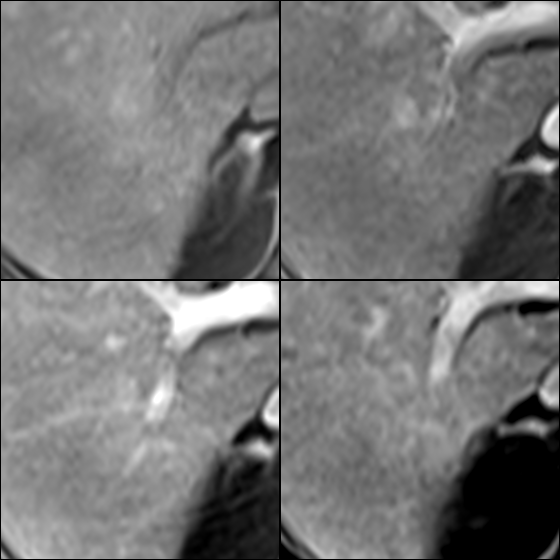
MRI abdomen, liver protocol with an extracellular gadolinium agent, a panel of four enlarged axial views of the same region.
Tiles from left to right. Upper row: pre-contrast T1; arterial phase. Lower row: portal venous phase; delayed phase.
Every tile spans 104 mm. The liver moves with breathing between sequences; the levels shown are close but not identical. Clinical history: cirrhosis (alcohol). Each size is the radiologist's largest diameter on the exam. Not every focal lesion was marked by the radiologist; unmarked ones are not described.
There is a 17 mm observation in segment VI. It is brighter than the liver on pre-contrast T1. It is hyperenhancing in the arterial phase. It is about isointense to the liver in the portal venous phase. It has nearly the same signal as the liver in the delayed phase and is bordered by an enhancing capsule. Washout was recorded for this lesion and is subtle at most on these views.
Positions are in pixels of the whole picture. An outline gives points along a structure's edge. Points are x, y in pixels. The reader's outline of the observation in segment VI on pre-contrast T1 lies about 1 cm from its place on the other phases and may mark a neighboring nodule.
On the delayed phase tile, the outline of the observation runs through (399, 368) (404, 368) (415, 381) (415, 397) (406, 406) (397, 404) (385, 386) (390, 374). LI-RADS LR-5. Diagnosed as hepatocellular carcinoma on imaging.